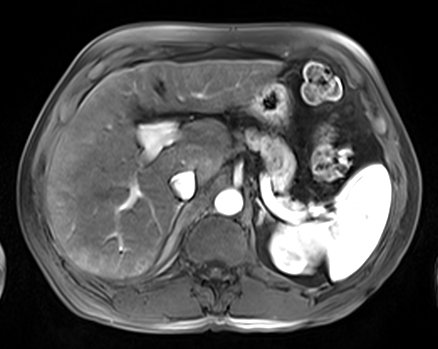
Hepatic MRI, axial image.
Arterial phase T1 with fat suppression.
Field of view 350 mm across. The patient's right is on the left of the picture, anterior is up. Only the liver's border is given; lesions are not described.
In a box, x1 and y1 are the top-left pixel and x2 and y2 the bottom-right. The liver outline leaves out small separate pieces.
The liver lies within x1=49 y1=62 x2=281 y2=274.